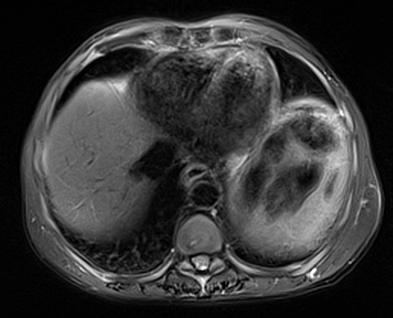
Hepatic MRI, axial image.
Fat-suppressed T2.
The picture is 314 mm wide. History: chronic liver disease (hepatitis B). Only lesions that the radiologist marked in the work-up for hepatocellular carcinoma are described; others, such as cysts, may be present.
No hepatocellular carcinoma was diagnosed in this patient.